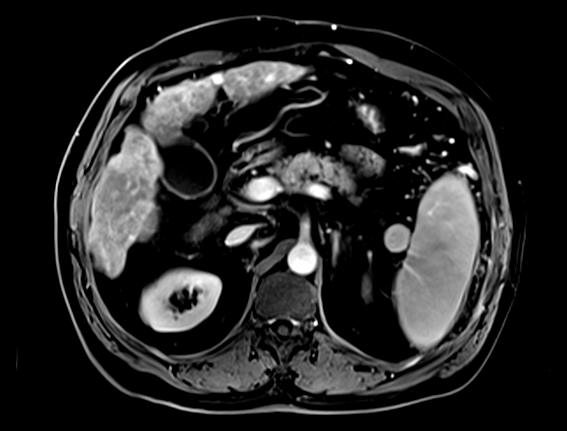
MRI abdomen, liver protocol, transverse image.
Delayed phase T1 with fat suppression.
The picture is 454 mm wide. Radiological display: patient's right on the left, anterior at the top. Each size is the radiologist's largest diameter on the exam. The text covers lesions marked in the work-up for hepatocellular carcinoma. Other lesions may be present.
A lesion of 48 mm in segment V is seen. It is brighter than the liver in the delayed phase. An enhancing capsule in the delayed phase was recorded for this lesion. Washout in the delayed phase was recorded for this lesion but is not obvious on this image.
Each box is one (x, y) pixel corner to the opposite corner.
Bounding box of the lesion: (112, 138) to (159, 178).